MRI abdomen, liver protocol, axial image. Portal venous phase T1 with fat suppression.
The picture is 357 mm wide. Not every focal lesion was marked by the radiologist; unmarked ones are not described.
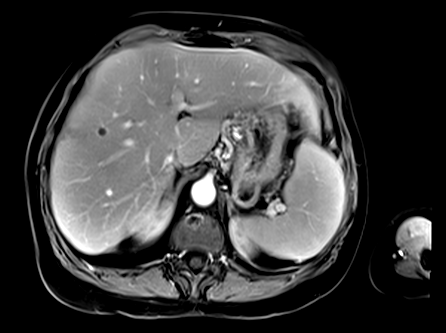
There is a nodule of 12 mm in segment VIII. It is darker than the liver in the portal venous phase. The radiologist also recorded an enhancing capsule in the portal venous phase.
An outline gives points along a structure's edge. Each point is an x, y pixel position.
The outline of the nodule runs through (98, 126) (107, 127) (108, 134) (104, 137) (97, 136) (96, 129). On the whole exam it was read as LI-RADS category LR-4 (probably HCC). Tissue diagnosis: moderately differentiated HCC.